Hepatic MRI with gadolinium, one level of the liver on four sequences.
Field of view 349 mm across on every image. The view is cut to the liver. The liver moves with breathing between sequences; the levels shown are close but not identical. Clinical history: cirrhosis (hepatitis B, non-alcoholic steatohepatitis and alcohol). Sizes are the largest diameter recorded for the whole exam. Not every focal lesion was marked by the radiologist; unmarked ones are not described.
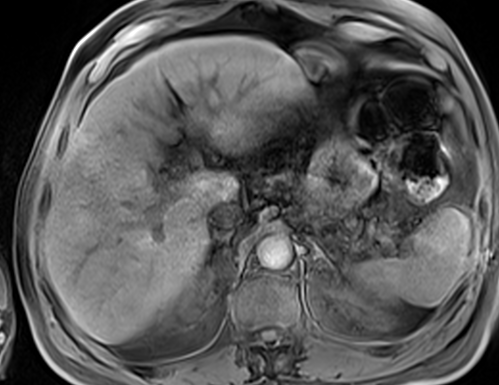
Image 1: Pre-contrast T1 with fat suppression.
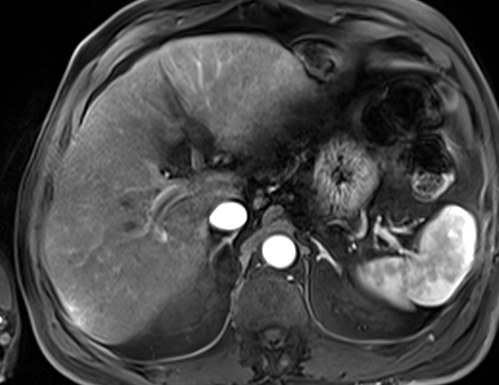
Image 2: Fat-suppressed T1, arterial phase.
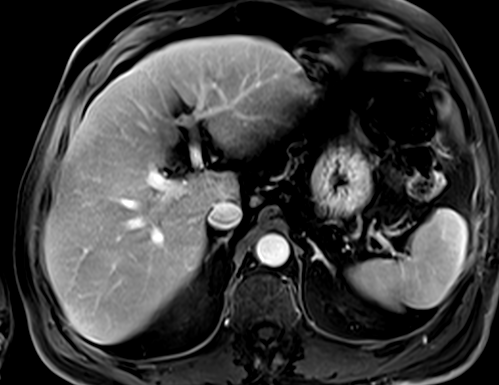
Image 3: T1 fat-sat after contrast, portal venous phase.
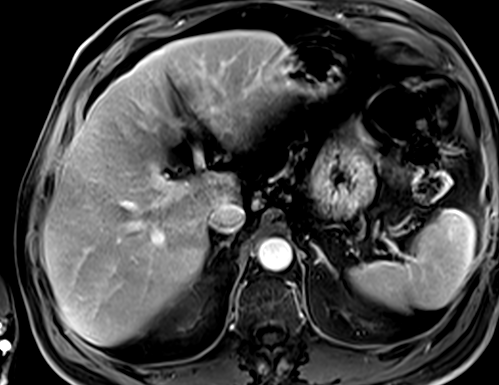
Image 4: T1 fat-sat after contrast, delayed phase.
No hepatocellular carcinoma was diagnosed in this patient.